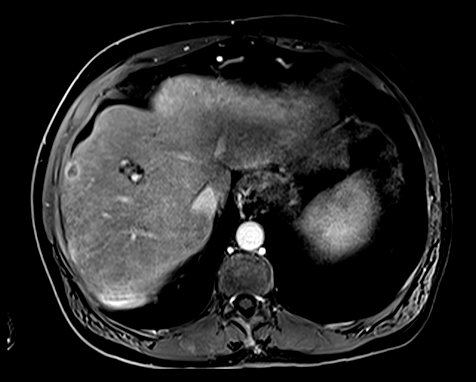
Liver MRI, axial image.
T1 fat-sat after contrast, portal venous phase.
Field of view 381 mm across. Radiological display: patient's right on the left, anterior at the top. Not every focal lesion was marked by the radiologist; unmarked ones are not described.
Reading: There is a 15 mm segment 8 observation. It washes out in the portal venous phase and is bordered by an enhancing capsule.
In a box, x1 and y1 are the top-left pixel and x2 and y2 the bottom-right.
The observation lies within x1=65 y1=161 x2=79 y2=180. Box from a second reader's outline: x1=65 y1=161 x2=77 y2=177.